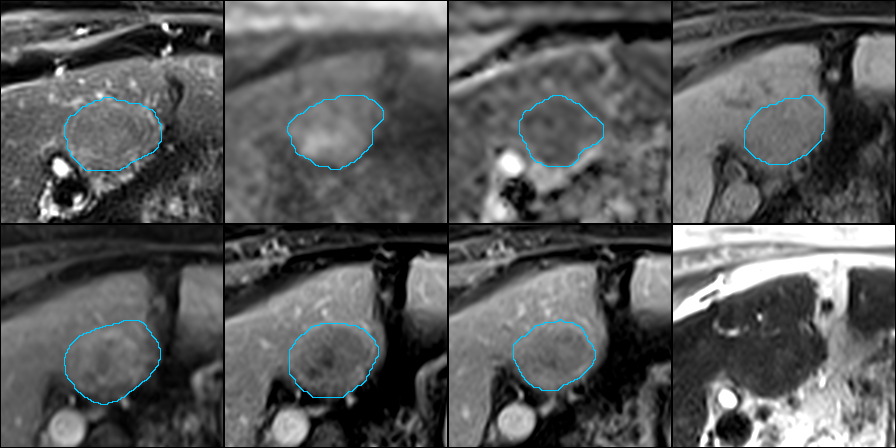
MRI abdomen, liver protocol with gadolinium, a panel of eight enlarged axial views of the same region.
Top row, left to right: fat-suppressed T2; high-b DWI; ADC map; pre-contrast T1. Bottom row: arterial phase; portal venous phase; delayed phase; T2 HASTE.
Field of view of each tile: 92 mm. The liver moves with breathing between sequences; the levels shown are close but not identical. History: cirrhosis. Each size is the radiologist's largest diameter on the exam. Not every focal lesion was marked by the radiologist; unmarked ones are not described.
- Findings: There is a 44 mm lesion in segment 4. It is about isointense to the liver on T2. It is mildly hyperintense on high b-value diffusion. It can be seen on the ADC map. It has low signal on pre-contrast T1. It is about isointense to the liver in the arterial phase. It shows washout in the portal venous phase. It washes out in the delayed phase. An enhancing capsule was recorded for this lesion. Arterial phase hyperenhancement was recorded for this lesion but is not obvious on these views.
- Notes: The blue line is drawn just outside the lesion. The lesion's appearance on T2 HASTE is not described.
- Impression: 44 mm lesion in segment 4. Major features: arterial phase hyperenhancement, washout and an enhancing capsule. Also recorded: fat in the lesion. LI-RADS LR-5. HCC by imaging criteria.